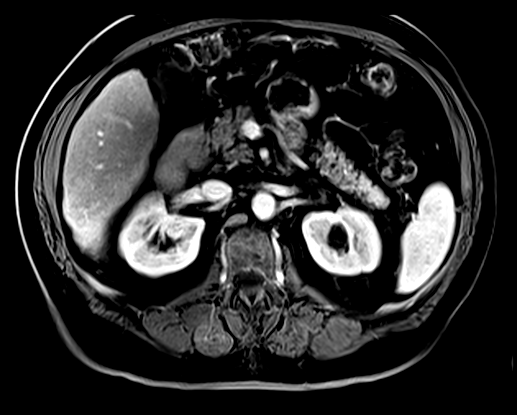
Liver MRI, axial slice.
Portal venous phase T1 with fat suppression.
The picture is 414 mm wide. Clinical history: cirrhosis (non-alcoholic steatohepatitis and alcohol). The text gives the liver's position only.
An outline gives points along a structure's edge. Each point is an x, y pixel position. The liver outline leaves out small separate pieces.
Liver outline: 130,71 137,71 142,76 142,81 147,86 155,107 155,136 153,138 152,146 148,150 150,168 148,170 148,175 137,191 112,217 109,225 109,240 107,242 106,249 99,255 91,255 82,248 72,230 69,218 64,214 64,182 67,175 67,163 71,156 72,138 79,122 102,97 103,93 117,77. A separate part of the liver in this plane: 196,126 201,128 199,133 199,146 206,155 206,158 199,166 195,166 192,161 186,160 184,163 184,176 180,185 173,191 168,191 161,186 156,174 158,162 174,145 182,133.